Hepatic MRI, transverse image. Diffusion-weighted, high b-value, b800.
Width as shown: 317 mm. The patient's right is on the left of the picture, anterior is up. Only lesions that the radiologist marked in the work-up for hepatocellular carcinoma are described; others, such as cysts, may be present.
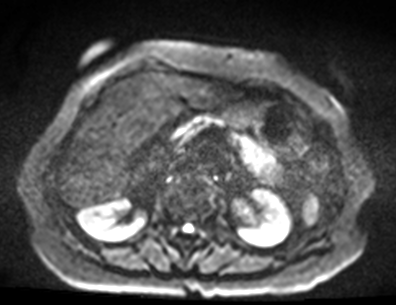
This image shows an observation of 32 mm in the liver. It can be seen on high b-value diffusion. It is cut away from its widest part here.
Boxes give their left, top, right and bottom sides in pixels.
The observation lies within left=223, top=101, right=253, bottom=126. On the whole exam it was read as LR-5 (definitely HCC). Tissue diagnosis: moderately differentiated HCC.